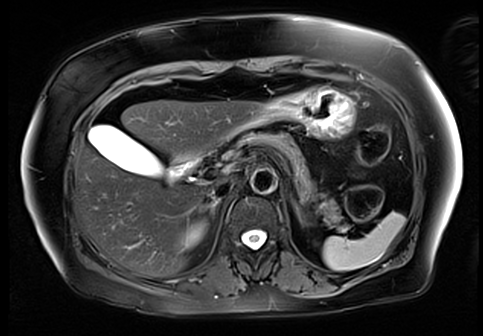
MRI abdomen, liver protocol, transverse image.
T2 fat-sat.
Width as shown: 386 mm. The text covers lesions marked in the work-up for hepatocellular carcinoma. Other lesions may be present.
No hepatocellular carcinoma was diagnosed in this patient. Chronic liver disease without cirrhosis.
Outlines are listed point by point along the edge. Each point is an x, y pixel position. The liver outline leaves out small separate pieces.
The outline of the liver runs through 87,152 125,176 130,178 138,177 147,183 156,183 159,189 167,189 173,186 188,186 196,188 201,192 198,212 187,224 178,240 178,248 185,259 181,269 173,272 148,272 135,266 130,266 123,260 103,249 97,243 81,217 77,205 78,173 80,171 83,157. A separate part of the liver in this plane: 168,101 185,102 188,104 249,102 252,104 258,104 258,106 255,114 243,121 240,121 216,138 193,144 185,144 174,149 166,149 146,140 129,129 124,120 124,115 127,110 142,104.